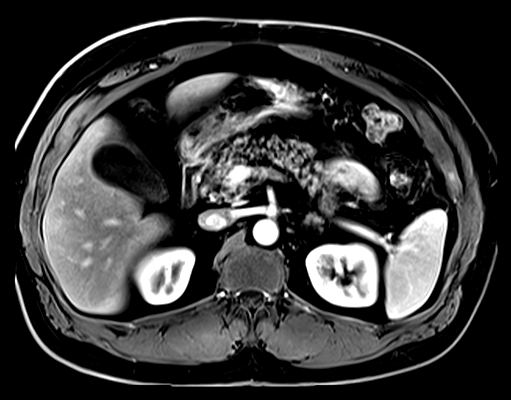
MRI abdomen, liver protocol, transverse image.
Portal venous phase T1 with fat suppression.
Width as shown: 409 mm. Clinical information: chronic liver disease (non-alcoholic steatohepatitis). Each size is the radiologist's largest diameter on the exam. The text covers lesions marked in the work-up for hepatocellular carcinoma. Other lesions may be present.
No hepatocellular carcinoma was diagnosed in this patient.
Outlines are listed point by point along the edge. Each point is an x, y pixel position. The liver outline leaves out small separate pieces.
Liver outline: 103,118 114,121 120,127 123,140 109,139 96,145 92,149 90,154 90,169 92,173 102,184 108,187 118,188 131,195 137,196 139,200 140,221 150,216 160,216 165,224 165,228 161,234 159,234 148,248 137,258 130,268 128,278 126,280 125,301 122,308 115,312 87,311 85,309 78,308 71,301 62,283 59,270 51,256 45,225 46,214 54,198 57,179 60,175 63,164 77,147 85,132. Another part of it: 213,73 228,73 235,74 237,76 184,114 177,115 168,110 168,98 176,87 198,77.